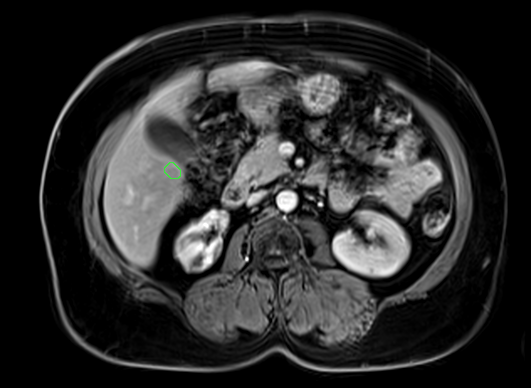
MRI abdomen, liver protocol, axial image.
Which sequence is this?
Fat-suppressed T1, delayed phase.
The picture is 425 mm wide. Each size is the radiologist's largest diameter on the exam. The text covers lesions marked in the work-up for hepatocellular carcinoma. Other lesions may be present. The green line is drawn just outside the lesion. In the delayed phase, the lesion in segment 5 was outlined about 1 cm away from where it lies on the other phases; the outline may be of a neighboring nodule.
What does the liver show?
Segment 5 lesion. It has nearly the same signal as the liver in the delayed phase.